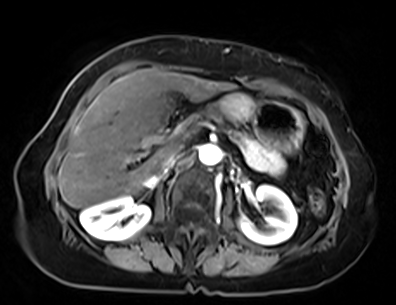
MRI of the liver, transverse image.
Fat-suppressed T1, arterial phase.
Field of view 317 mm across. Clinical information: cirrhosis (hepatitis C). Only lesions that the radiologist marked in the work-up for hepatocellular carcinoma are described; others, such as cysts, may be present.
A 3.2 cm mass in the liver is seen. It is visible in the arterial phase. Reading of the full exam: LR-5 (definitely HCC). Tissue diagnosis: moderately differentiated HCC.